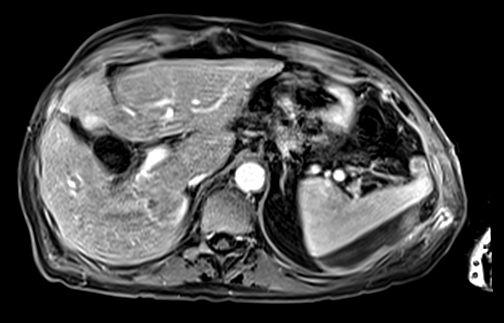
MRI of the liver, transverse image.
T1 fat-sat after contrast, portal venous phase.
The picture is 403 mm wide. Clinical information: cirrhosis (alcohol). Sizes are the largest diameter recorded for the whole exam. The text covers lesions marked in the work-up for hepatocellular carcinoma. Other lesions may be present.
A 3.5 cm observation in segment 7 is seen. It washes out in the portal venous phase and has an enhancing capsule. Reading of the full exam: LI-RADS LR-5. Biopsy showed well differentiated hepatocellular carcinoma.